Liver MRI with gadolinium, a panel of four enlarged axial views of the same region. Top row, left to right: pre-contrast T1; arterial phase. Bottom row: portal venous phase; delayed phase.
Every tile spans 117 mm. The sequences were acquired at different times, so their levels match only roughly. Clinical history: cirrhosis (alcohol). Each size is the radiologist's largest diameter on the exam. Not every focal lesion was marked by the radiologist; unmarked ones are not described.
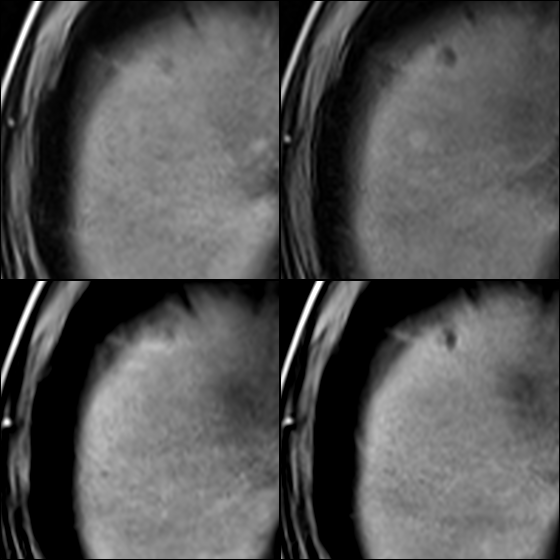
{"findings": "This image shows a nodule of 9 mm in segment VIII. It shows arterial phase hyperenhancement. It cannot be told from the liver on pre-contrast T1.",
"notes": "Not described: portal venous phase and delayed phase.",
"impression": "9 mm segment VIII nodule. LI-RADS LR-4. The radiologist's working diagnosis was a dysplastic nodule."}